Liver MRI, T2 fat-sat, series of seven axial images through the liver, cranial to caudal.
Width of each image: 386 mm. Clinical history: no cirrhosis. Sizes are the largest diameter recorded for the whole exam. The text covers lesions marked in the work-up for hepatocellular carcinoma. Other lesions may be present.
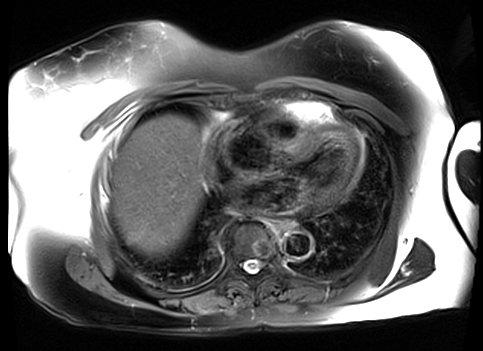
1.
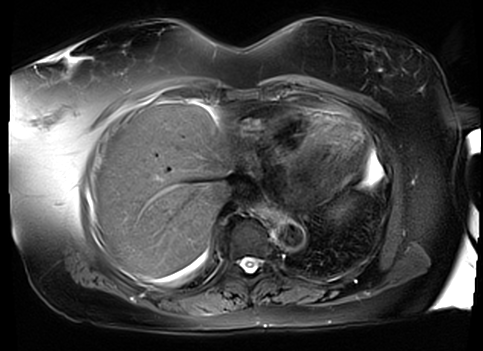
2.
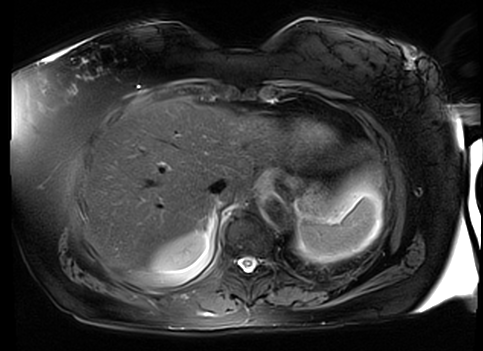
3.
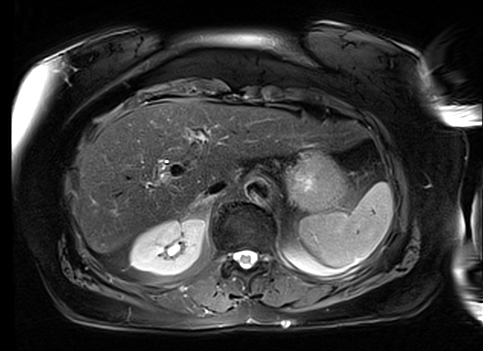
4.
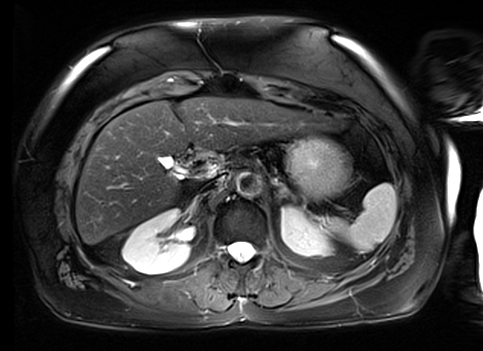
5.
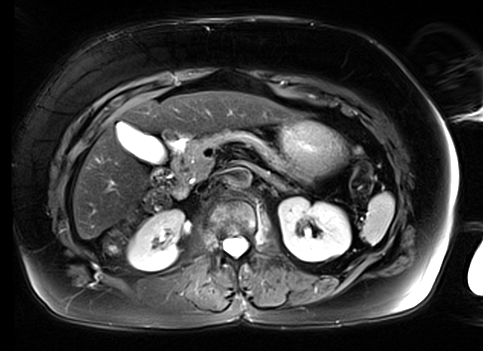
6.
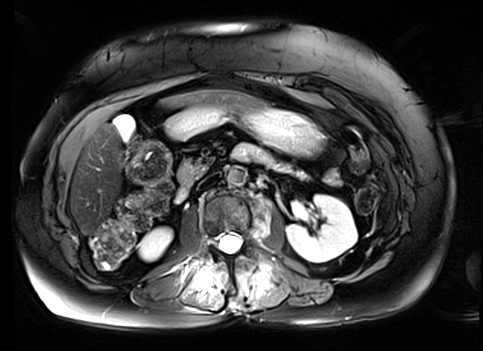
7.
Impression: No HCC was found on this exam.